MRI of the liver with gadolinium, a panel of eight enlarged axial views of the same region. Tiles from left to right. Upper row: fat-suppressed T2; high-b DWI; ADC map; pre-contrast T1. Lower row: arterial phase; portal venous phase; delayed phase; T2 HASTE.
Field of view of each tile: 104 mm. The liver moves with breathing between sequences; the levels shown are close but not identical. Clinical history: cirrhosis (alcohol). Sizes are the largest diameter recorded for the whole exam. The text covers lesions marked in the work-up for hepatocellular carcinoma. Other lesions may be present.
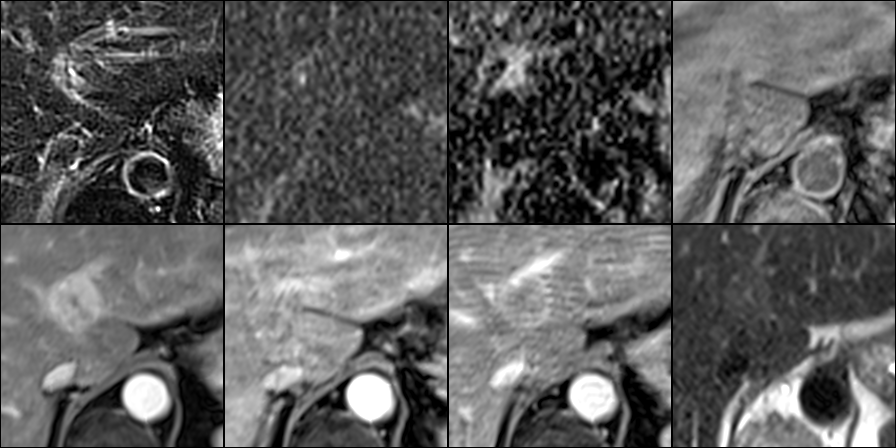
This image shows a lesion in segments 2 and 4. It is mildly hyperintense on T2. It has nearly the same signal as the liver on pre-contrast T1. It enhances more than the liver in the arterial phase. It is about isointense to the liver in the portal venous phase. It has nearly the same signal as the liver in the delayed phase. An enhancing capsule was recorded for this lesion. Washout was recorded for this lesion and is subtle at most on these views.
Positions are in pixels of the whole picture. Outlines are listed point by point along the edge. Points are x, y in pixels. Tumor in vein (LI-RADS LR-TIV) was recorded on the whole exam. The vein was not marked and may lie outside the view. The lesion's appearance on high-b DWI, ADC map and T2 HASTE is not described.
Outline of the lesion on the arterial phase tile: 80,266 85,269 96,268 92,279 103,282 106,295 114,300 116,312 90,337 89,341 66,343 37,317 35,294 38,288. Tissue diagnosis: well differentiated HCC.